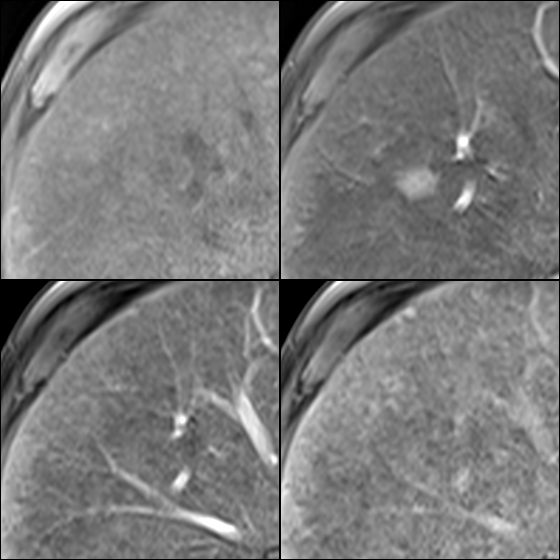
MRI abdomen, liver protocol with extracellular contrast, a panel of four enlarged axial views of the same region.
Top row, left to right: pre-contrast T1; arterial phase. Bottom row: portal venous phase; delayed phase.
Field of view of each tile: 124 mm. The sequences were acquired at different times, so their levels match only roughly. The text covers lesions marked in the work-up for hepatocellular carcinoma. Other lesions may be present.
Reading: A 17 mm segment 8 nodule is seen. It is slightly brighter than the liver on pre-contrast T1. It is hyperenhancing in the arterial phase. It is not visible in the portal venous phase or in the delayed phase.
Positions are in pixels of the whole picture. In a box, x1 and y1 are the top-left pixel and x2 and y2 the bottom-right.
On the pre-contrast T1 tile, the nodule lies within x1=124 y1=173 x2=154 y2=197.
Conclusion: 17 mm segment 8 nodule. Major features: arterial phase hyperenhancement. LR-3, intermediate probability of malignancy. Recorded as a presumed dysplastic nodule; not diagnosed as HCC.